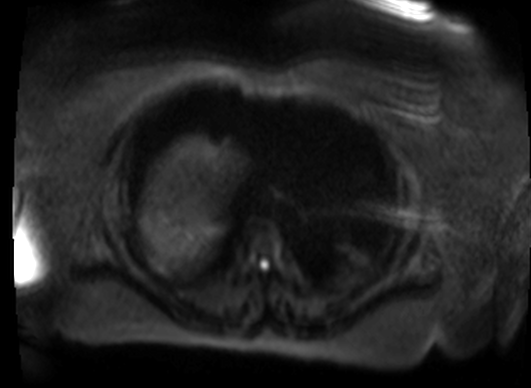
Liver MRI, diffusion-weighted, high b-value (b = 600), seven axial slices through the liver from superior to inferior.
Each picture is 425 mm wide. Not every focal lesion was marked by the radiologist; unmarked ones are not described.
Image 1
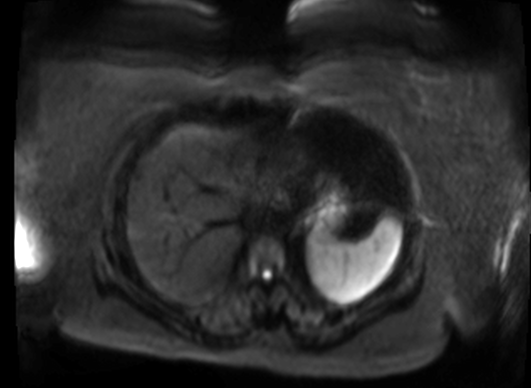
Image 2
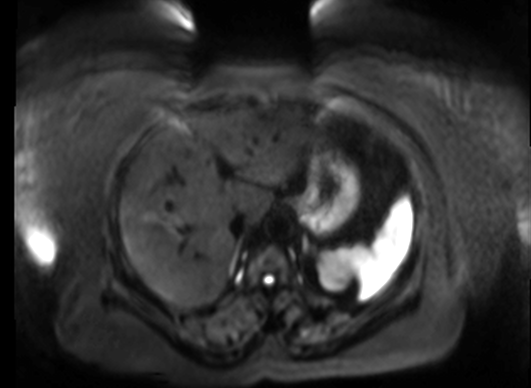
Image 3
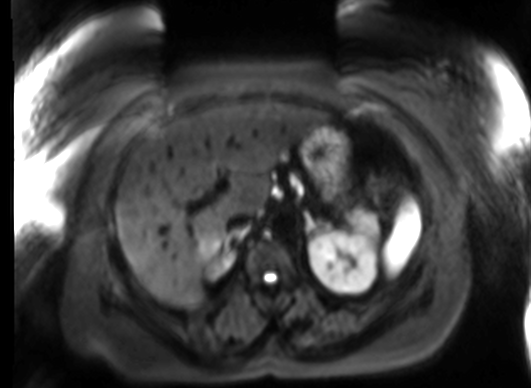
Image 4: A 30 mm lesion in segment 7 is hyperintense on high b-value diffusion.
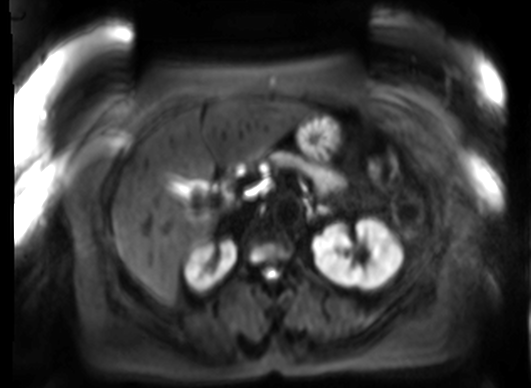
Image 5
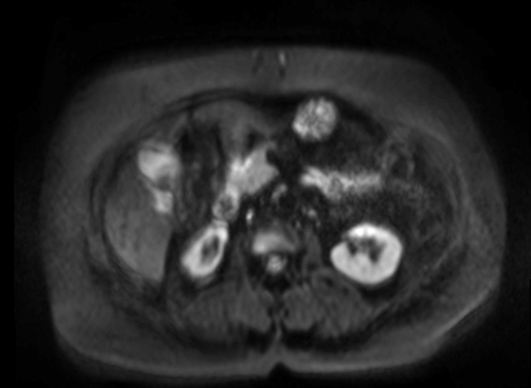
Image 6: An 18 mm lesion in segment 5 is brighter than the liver on high b-value diffusion.
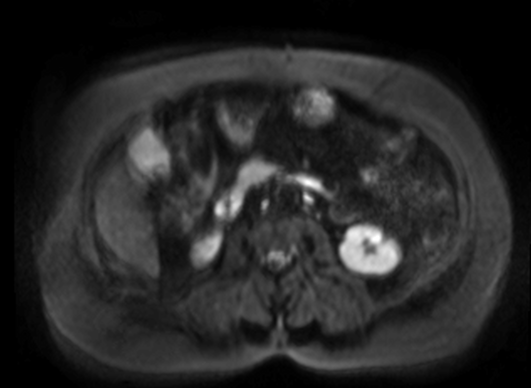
Image 7
Conclusion: Two lesions marked on this exam: 30 mm lesion in segment 7, LR-5, biopsy-proven HCC; 18 mm lesion in segment 5, LR-5, HCC by imaging. Recorded pattern: multiple tumors; Barcelona criteria: early stage. Known cirrhosis. Background liver as recorded for the exam: no cirrhotic distortion.